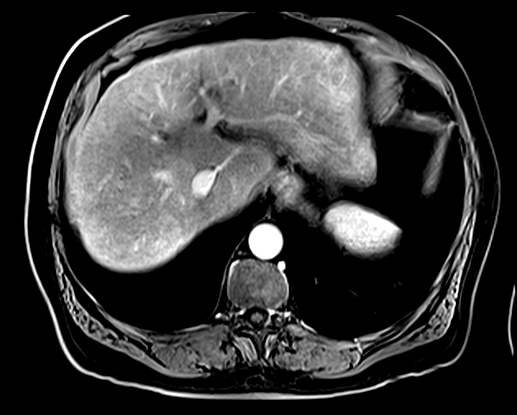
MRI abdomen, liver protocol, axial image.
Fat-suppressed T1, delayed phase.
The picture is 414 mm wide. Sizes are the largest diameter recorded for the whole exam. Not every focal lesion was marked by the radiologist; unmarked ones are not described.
Findings: This image shows a nodule of 28 mm in segment VII. It is about isointense to the liver in the delayed phase. It is cut away from its widest part here. The radiologist also recorded washout in the delayed phase, which is at most subtle on this image.
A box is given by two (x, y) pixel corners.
Bounding box of the nodule: (163, 218)-(178, 237).
IMPRESSION: With all sequences, the radiologist's category is LR-5 (definitely HCC). Biopsy: well differentiated hepatocellular carcinoma.